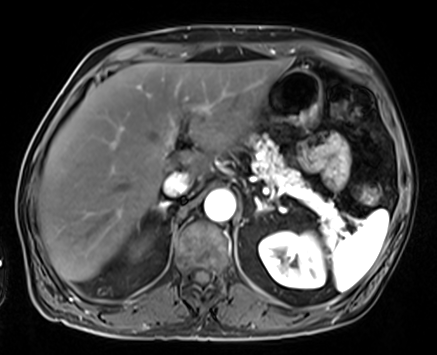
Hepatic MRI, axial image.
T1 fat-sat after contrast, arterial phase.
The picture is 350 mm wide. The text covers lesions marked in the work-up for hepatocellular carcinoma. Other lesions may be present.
- Impression: No HCC was found on this exam. No cirrhosis was recorded.
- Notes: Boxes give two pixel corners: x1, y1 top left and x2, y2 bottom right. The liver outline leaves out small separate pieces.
Bounding box of the liver: x1=42 y1=60 x2=291 y2=278.